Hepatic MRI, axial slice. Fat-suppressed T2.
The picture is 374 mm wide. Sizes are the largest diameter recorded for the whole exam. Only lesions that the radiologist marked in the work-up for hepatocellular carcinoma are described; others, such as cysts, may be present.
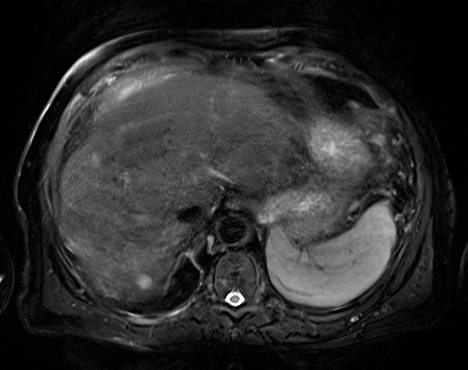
This image shows a 15 mm segment 7 observation. It has high signal on T2. With all sequences, the radiologist's category is LI-RADS LR-2. Recorded as a hemangioma.